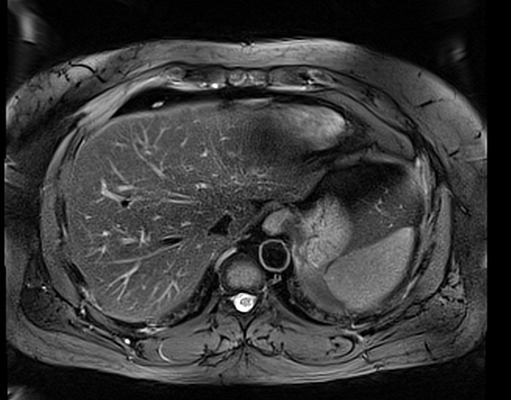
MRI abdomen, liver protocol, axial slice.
T2 fat-sat.
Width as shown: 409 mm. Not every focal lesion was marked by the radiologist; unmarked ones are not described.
No hepatocellular carcinoma was diagnosed in this patient. Chronic liver disease without cirrhosis.
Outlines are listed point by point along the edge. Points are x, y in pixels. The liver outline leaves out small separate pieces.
The liver's border passes through (200, 105) (212, 105) (219, 112) (229, 112) (237, 107) (245, 107) (255, 112) (256, 116) (253, 119) (244, 140) (244, 153) (250, 165) (258, 170) (289, 168) (292, 175) (286, 184) (277, 192) (270, 195) (261, 195) (259, 197) (249, 198) (247, 200) (249, 212) (233, 231) (229, 230) (232, 223) (232, 215) (228, 211) (223, 211) (214, 220) (208, 229) (208, 234) (222, 235) (224, 243) (205, 257) (205, 262) (200, 275) (181, 300) (170, 308) (147, 317) (125, 317) (123, 315) (118, 315) (111, 312) (100, 300) (75, 251) (73, 229) (70, 221) (70, 195) (72, 192) (73, 178) (75, 176) (76, 168) (84, 153) (87, 143) (96, 134) (108, 127) (147, 113) (193, 109).